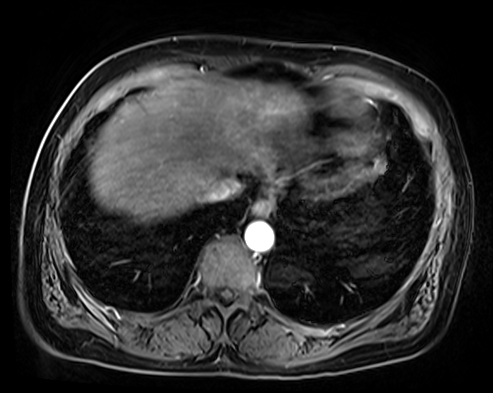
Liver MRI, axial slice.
Fat-suppressed T1, arterial phase.
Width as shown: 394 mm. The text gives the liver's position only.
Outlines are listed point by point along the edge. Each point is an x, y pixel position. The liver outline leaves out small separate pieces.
The outline of the liver runs through 228,79 250,80 289,87 303,102 303,106 301,108 301,119 295,126 286,129 274,129 270,134 279,146 280,150 280,163 276,172 271,177 265,179 259,178 251,170 239,167 234,168 228,173 217,178 208,187 200,204 194,204 189,209 159,218 128,217 107,209 99,202 93,186 93,169 95,165 96,151 101,133 107,123 114,116 121,110 139,101 149,99 184,83 200,80.